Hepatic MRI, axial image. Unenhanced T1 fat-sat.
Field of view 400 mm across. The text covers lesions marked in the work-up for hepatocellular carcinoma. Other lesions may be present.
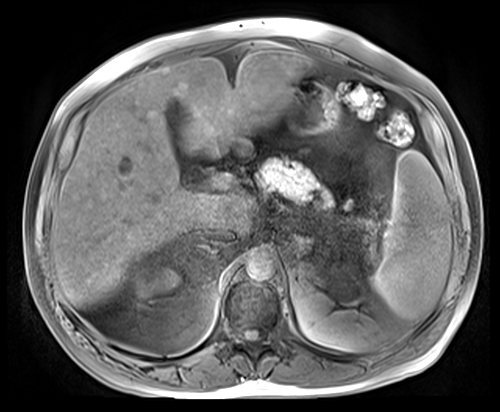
Findings: 42 mm lesion in segment III. It is about isointense to the liver on pre-contrast T1.